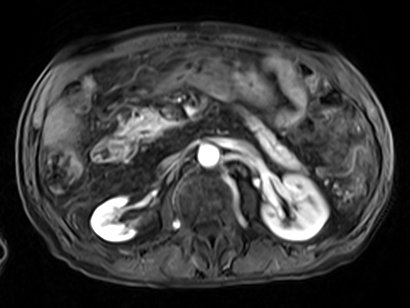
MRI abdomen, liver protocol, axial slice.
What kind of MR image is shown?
Arterial phase T1 with fat suppression.
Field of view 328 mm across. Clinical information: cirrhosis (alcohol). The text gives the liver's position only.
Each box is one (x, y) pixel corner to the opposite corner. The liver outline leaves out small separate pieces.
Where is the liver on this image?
Bounding box of the liver: (43, 96) to (79, 142).